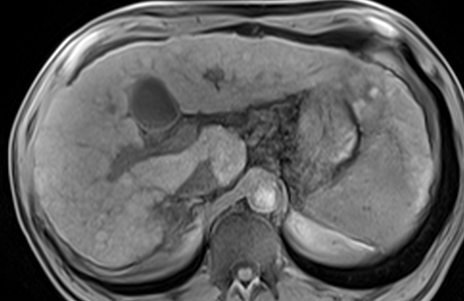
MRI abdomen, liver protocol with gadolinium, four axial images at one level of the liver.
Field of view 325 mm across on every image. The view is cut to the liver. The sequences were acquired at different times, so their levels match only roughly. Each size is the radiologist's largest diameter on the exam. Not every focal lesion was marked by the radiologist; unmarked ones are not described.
1. Fat-suppressed T1 before contrast. The 15 mm lesion in segment VII has no correlate on pre-contrast T1.
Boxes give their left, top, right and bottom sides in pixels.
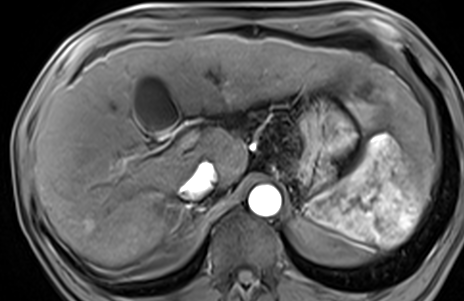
2. T1 fat-sat after contrast, arterial phase. The lesion enhances more than the liver in the arterial phase. Bounding box of the lesion: left=85, top=219, right=95, bottom=231.
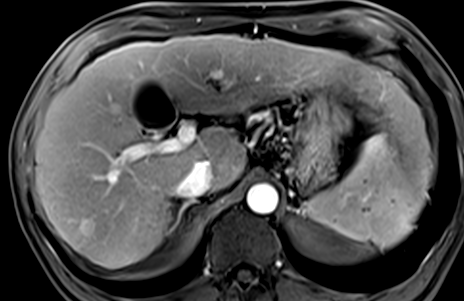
3. Portal venous phase T1 with fat suppression. The lesion stays brighter than the liver in the portal venous phase (no washout). Bounding box of the lesion: left=81, top=219, right=94, bottom=235.
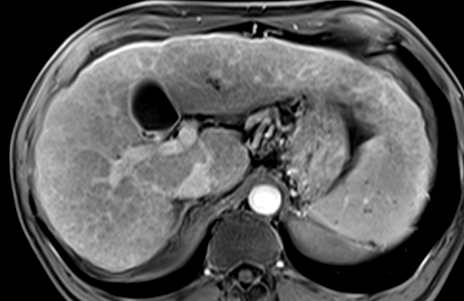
4. Delayed phase T1 with fat suppression. The lesion washes out in the delayed phase and has an enhancing capsule. Bounding box of the lesion: left=87, top=223, right=97, bottom=237.
Summary: 15 mm segment VII lesion. Major LI-RADS features recorded: arterial phase hyperenhancement, washout and an enhancing capsule. LI-RADS category LR-5 (definitely HCC). Diagnosed as hepatocellular carcinoma on imaging.